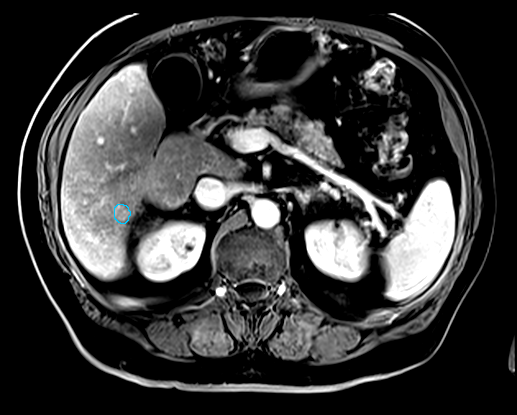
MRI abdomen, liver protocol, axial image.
Fat-suppressed T1, delayed phase.
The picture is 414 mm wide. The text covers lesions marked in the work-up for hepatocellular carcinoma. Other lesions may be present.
- Findings: There is a 12 mm nodule in segment VI. It has nearly the same signal as the liver in the delayed phase and shows no capsule. The radiologist also recorded washout in the delayed phase, which is at most subtle on this image.
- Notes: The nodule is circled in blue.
- Impression: Reading of the full exam: LI-RADS category LR-5 (definitely HCC). HCC by imaging criteria.